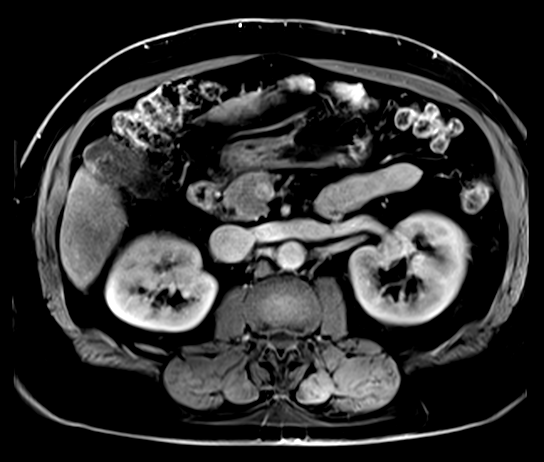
MRI of the liver, axial image.
Fat-suppressed T1, portal venous phase.
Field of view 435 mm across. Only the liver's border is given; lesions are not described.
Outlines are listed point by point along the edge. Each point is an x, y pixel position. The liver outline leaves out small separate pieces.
The liver's border passes through 81,171 88,173 96,183 108,188 113,193 123,219 121,231 112,243 103,261 86,279 84,286 81,288 71,275 65,262 64,254 64,225 67,217 67,207 69,205 70,195. Another part of it: 252,97 269,97 272,100 255,110 235,117 223,118 214,113 215,111 233,103.